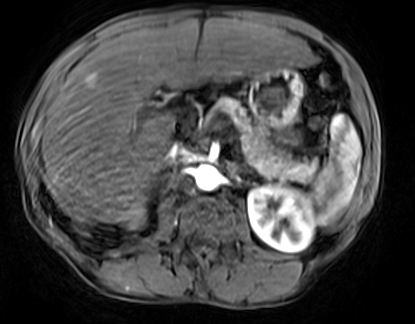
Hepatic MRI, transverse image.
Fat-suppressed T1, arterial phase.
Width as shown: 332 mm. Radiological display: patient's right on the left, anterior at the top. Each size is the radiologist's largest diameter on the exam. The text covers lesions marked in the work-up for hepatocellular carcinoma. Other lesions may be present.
22 mm segment 5 nodule. It is hyperenhancing in the arterial phase. This slice passes off its center.